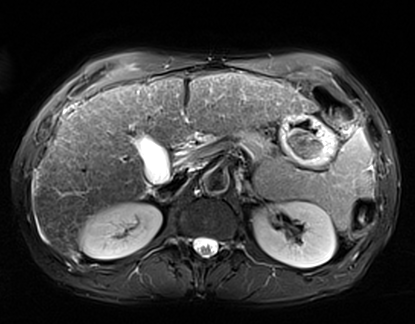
Hepatic MRI, axial slice.
T2 fat-sat.
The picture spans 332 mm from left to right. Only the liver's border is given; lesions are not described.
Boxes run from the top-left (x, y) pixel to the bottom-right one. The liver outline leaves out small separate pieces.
The liver lies within (39, 79) to (311, 242).